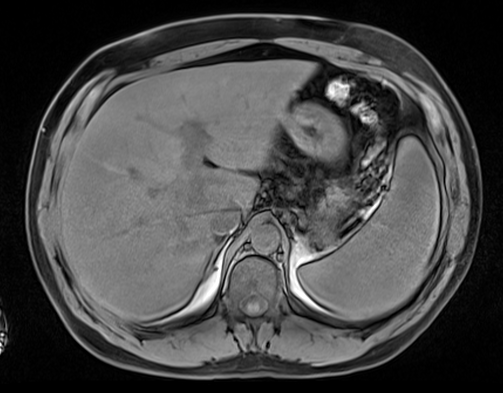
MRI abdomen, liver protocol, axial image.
Fat-suppressed T1 before contrast.
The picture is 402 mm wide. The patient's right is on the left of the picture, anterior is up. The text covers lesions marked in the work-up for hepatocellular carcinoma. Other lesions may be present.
FINDINGS: 2.2 cm observation in segment 8. It has nearly the same signal as the liver on pre-contrast T1. A 7.0 cm segment 1 observation is seen. It has nearly the same signal as the liver on pre-contrast T1.
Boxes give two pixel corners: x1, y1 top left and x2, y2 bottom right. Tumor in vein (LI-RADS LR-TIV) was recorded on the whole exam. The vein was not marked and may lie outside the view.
Position of the observation in segment 8: x1=109 y1=149 x2=125 y2=169. The observation in segment 1 lies within x1=175 y1=168 x2=250 y2=211.
Summary: Whole exam. The observation in segment 8: LR-3, biopsy-proven dysplastic nodule. The observation in segment 1: recorded as HCC.